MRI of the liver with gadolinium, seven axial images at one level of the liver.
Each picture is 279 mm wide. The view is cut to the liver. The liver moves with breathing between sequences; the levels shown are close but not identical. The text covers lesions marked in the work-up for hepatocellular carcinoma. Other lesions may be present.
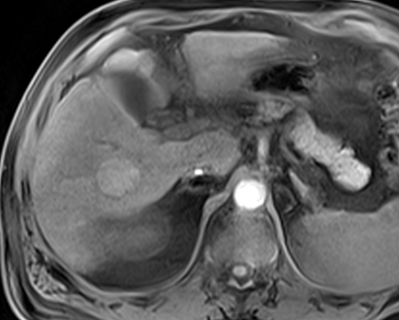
Image 1 of 7: Pre-contrast T1 with fat suppression. A lesion of 34 mm in segment V has high signal on pre-contrast T1.
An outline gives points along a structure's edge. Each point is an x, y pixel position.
Outline of the lesion: 109,158 126,158 136,166 138,170 138,185 136,188 126,192 124,195 108,195 104,192 99,184 97,166.
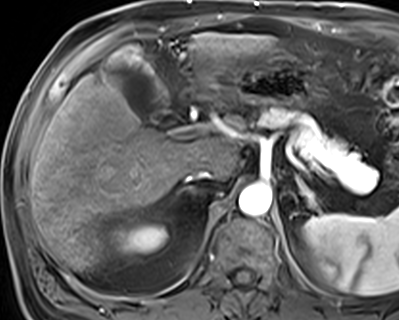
Image 2 of 7: T1 fat-sat after contrast, arterial phase. The lesion is about isointense to the liver in the arterial phase. Outline of the lesion: 113,155 117,157 130,157 136,161 140,171 140,183 136,189 125,194 107,194 101,188 97,176 99,163 103,159.
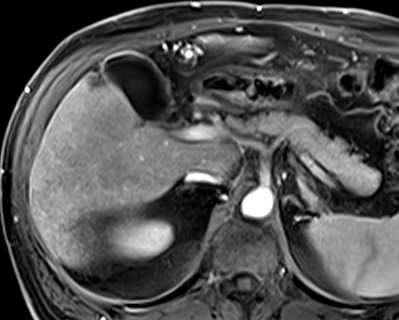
Image 3 of 7: Fat-suppressed T1, portal venous phase. The lesion is darker than the liver in the portal venous phase (washout). Outline of the lesion: 115,154 130,154 136,160 140,172 140,181 129,190 118,192 108,191 104,189 99,182 99,176 97,174 99,164 105,158.
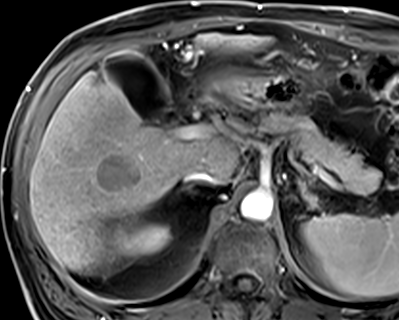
Image 4 of 7: T1 fat-sat after contrast, delayed phase. The lesion is darker than the liver in the delayed phase (washout). Outline of the lesion: 109,154 126,154 134,160 140,172 140,179 131,190 119,193 108,193 97,184 97,166 101,158.
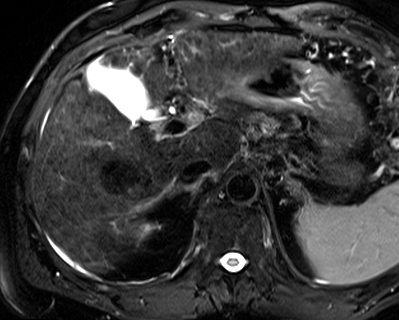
Image 5 of 7: Fat-suppressed T2. The lesion is hypointense on T2. The outline of the lesion runs through 111,159 129,159 136,166 134,182 130,189 124,193 111,192 105,187 101,179 103,175 103,167.
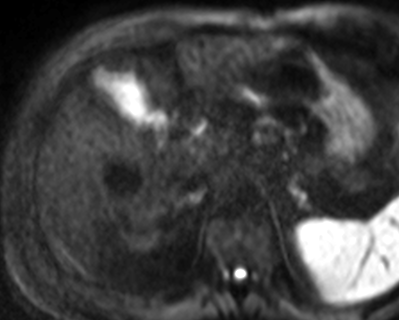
Image 6 of 7: DWI at high b-value (b = 600 s/mm²). The lesion is visible on high b-value diffusion. Outline of the lesion: 116,150 126,150 135,159 135,166 140,175 139,185 128,195 118,199 108,197 100,189 99,172 100,158 106,153.
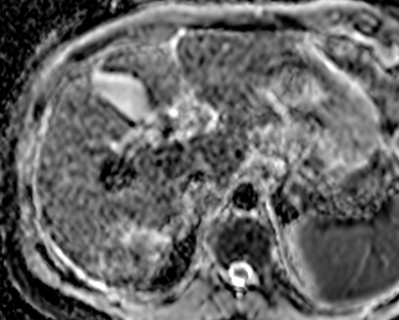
Image 7 of 7: ADC map. The lesion is visible on the ADC map. Outline of the lesion: 109,159 127,160 133,164 135,170 133,177 122,190 108,190 100,178 100,168 102,164.
Description: An enhancing capsule was recorded for this lesion. Arterial phase hyperenhancement was recorded for this lesion but is not obvious on these images.
IMPRESSION: Lesion of 34 mm in segment V. Major features: arterial phase hyperenhancement, washout and an enhancing capsule. Further features on the exam: nodule-in-nodule architecture and fat in the lesion. LI-RADS LR-5. Biopsy: well differentiated hepatocellular carcinoma.